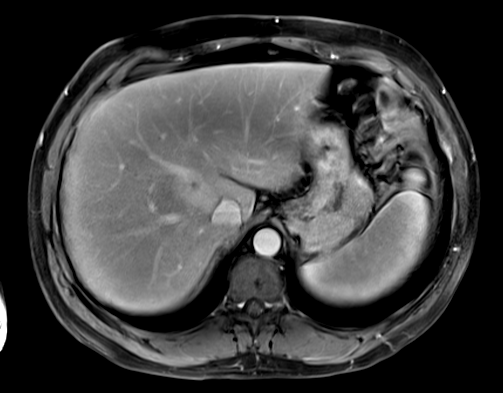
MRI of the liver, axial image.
Fat-suppressed T1, portal venous phase.
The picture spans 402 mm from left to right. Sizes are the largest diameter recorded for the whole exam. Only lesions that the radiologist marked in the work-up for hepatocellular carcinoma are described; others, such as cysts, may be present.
FINDINGS: There is a 70 mm mass in segment I. It has nearly the same signal as the liver in the portal venous phase. It is cut away from its widest part here. The radiologist also recorded an enhancing capsule in the portal venous phase. Washout in the portal venous phase was recorded for this lesion and is subtle at most on this image.
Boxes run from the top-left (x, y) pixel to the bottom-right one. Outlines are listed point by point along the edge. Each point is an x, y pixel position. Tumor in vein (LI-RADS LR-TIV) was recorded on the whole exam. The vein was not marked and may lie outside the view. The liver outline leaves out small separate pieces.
Position of the mass: (174, 173) to (218, 211).
Impression: Recorded as hepatocellular carcinoma.
The liver's border passes through 248,65 315,65 323,66 325,68 317,79 302,118 293,153 293,167 287,180 279,186 270,186 263,183 254,183 252,181 233,177 225,172 218,172 217,173 221,178 237,185 250,194 250,208 243,219 241,206 234,198 224,194 218,200 208,217 208,220 221,226 237,226 221,237 213,252 182,297 169,306 157,310 124,307 106,300 90,288 77,273 72,260 64,209 64,177 66,171 73,163 86,124 98,107 106,100 132,86 151,79 180,77 207,69.